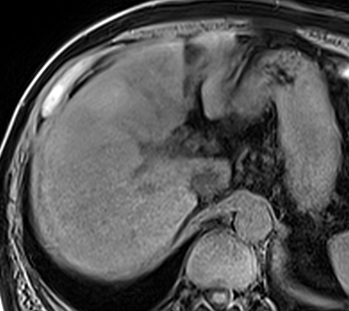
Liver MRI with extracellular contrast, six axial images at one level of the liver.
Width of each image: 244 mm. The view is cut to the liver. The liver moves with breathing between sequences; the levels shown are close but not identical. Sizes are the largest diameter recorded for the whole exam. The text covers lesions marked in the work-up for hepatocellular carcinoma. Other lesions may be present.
1. Unenhanced T1 fat-sat. A lesion of 35 mm in segment 8 has nearly the same signal as the liver on pre-contrast T1.
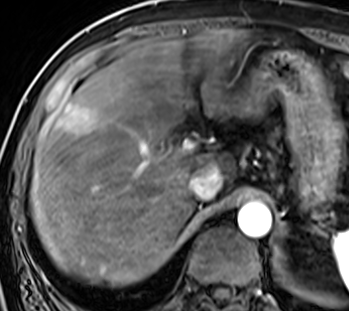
2. Fat-suppressed T1, arterial phase. The 35 mm lesion in segment 8 is hyperenhancing in the arterial phase.
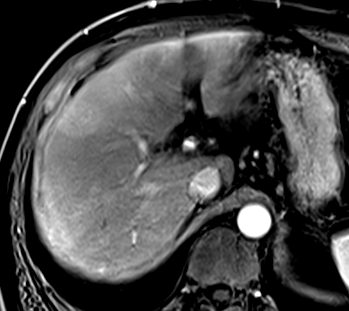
3. Portal venous phase T1 with fat suppression. The 35 mm lesion in segment 8 is brighter than the liver in the portal venous phase and shows no capsule.
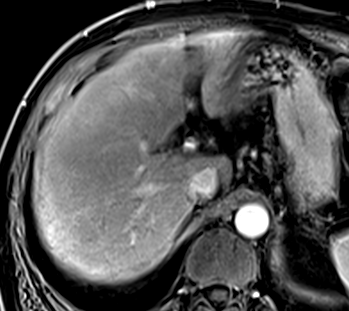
4. Fat-suppressed T1, delayed phase. The 35 mm lesion in segment 8 is brighter than the liver in the delayed phase.
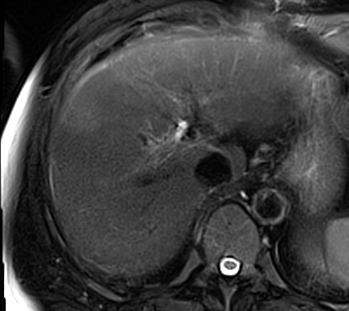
5. T2 fat-sat. The 35 mm lesion in segment 8 is mildly hyperintense on T2.
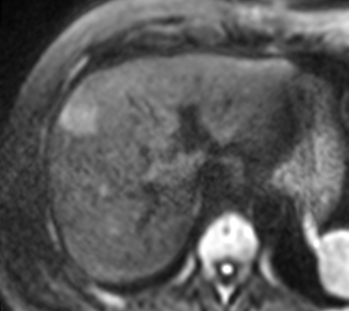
6. DWI at high b-value, b800. The 35 mm lesion in segment 8 has high signal on high b-value diffusion.
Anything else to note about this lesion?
The radiologist also recorded washout, which is hard to see on these images.
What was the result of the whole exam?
35 mm lesion in segment 8. Major LI-RADS features recorded: arterial phase hyperenhancement and washout. Also recorded: fat in the lesion. LI-RADS category LR-5 (definitely HCC). Biopsy: well differentiated hepatocellular carcinoma. Also in view: a 9 mm segment 8 lesion (LR-4, presumed dysplastic nodule).